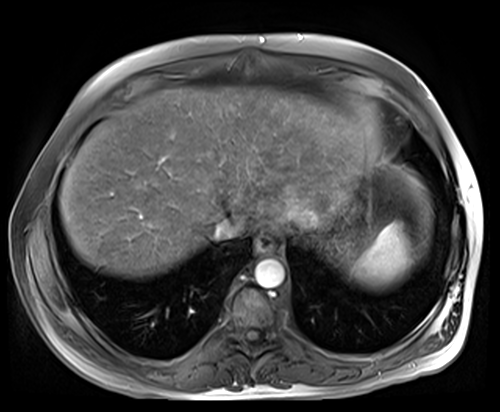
MRI of the liver, axial slice.
T1 fat-sat after contrast, arterial phase.
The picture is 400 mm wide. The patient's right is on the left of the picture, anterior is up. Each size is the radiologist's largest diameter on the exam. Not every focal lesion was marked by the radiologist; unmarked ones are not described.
Findings: A 28 mm observation in segment 2 is seen. It shows arterial phase hyperenhancement.
Conclusion: Reading of the full exam: LR-5 (definitely HCC). Diagnosed as hepatocellular carcinoma on imaging.